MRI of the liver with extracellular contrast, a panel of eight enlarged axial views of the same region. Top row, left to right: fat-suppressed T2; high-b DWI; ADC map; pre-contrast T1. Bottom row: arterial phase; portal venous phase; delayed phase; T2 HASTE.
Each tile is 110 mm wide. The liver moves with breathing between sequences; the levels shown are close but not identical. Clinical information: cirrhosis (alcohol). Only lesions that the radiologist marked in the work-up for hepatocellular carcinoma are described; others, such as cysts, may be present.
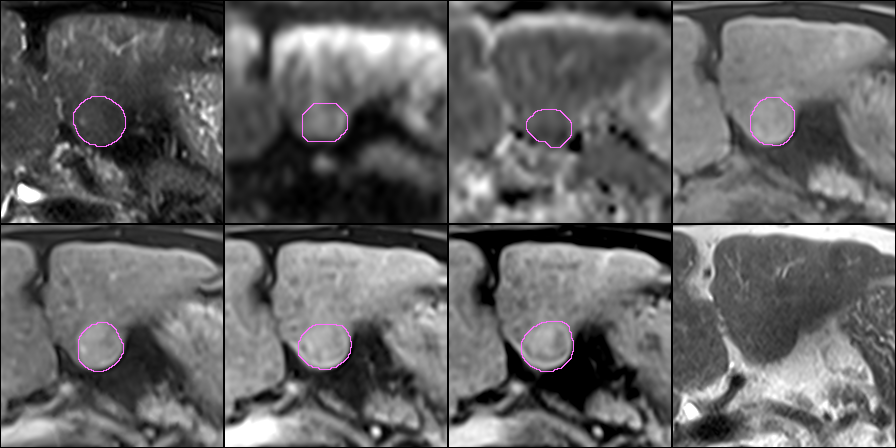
- Findings: A 2.5 cm segment 3 nodule is seen. It has nearly the same signal as the liver on T2. It is mildly hyperintense on high b-value diffusion. It can be seen on the ADC map. It has high signal on pre-contrast T1. It is hyperintense in the arterial phase. It is about isointense to the liver in the portal venous phase. It is brighter than the liver in the delayed phase and has an enhancing capsule. The radiologist also recorded washout, which is at most subtle on these views.
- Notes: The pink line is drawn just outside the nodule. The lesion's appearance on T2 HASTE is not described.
- Impression: 2.5 cm segment 3 nodule. Major LI-RADS features recorded: arterial phase hyperenhancement, washout and an enhancing capsule. Also recorded: fat in the lesion. LR-5 (definitely HCC). Diagnosed as hepatocellular carcinoma on imaging.